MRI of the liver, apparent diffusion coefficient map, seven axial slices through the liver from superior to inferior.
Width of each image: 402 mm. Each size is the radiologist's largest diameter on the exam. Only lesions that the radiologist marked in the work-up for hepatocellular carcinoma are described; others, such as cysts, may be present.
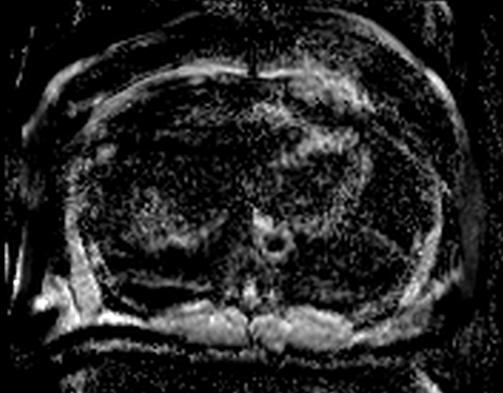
1.
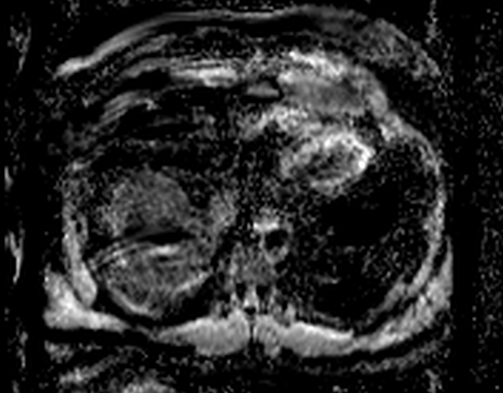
2.
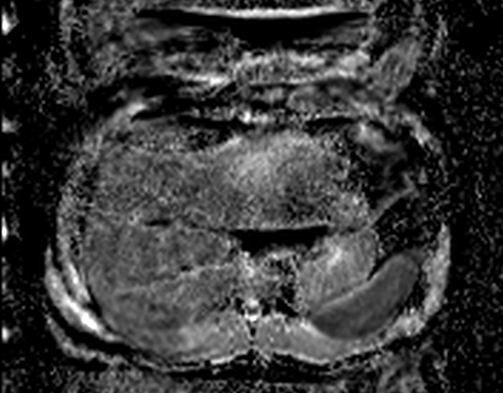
3.
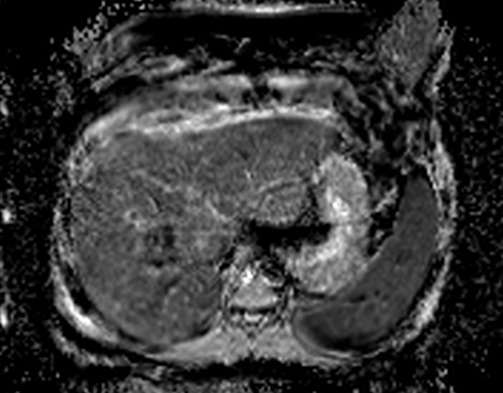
4. A 70 mm segment 1 lesion can be seen on the ADC map.
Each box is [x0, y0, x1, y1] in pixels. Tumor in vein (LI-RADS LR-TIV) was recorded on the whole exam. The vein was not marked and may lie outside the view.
Position of the lesion in segment 1: [176, 215, 238, 262].
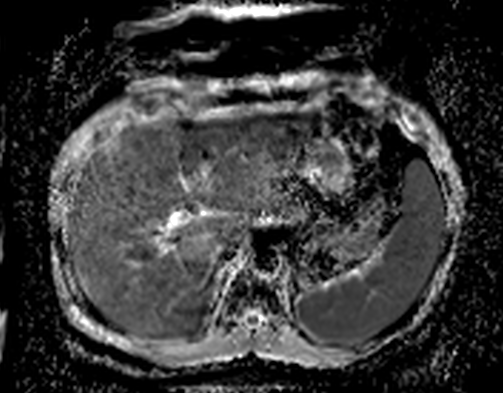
5.
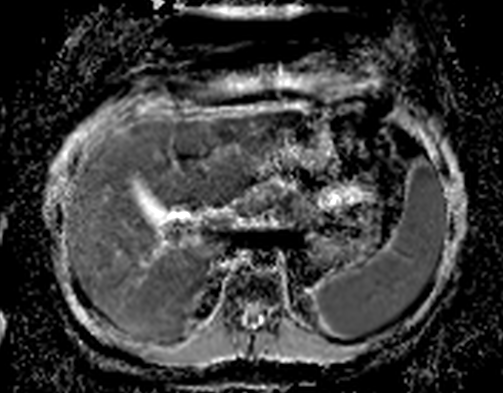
6.
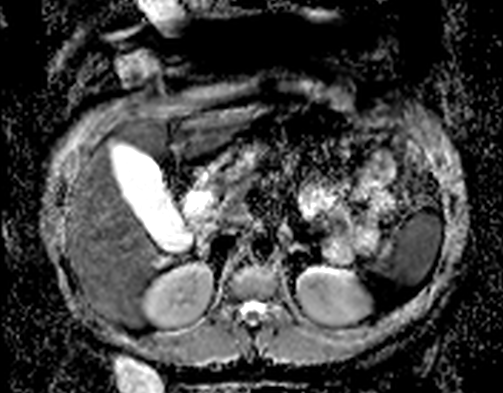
7.
- Findings: The lesion of 19 mm in segment 7 has no correlate on the ADC map. The 22 mm segment 8 lesion cannot be told from the liver on the ADC map. The 24 mm segment 5 lesion cannot be told from the liver on the ADC map.
- Impression: Marked on the whole exam (four): 19 mm segment 7 lesion, LR-5, biopsy-proven HCC; 24 mm segment 5 lesion, LR-3, presumed dysplastic nodule; 70 mm lesion in segment 1, recorded as HCC; 22 mm segment 8 lesion, LR-3, biopsy-proven dysplastic nodule. Multiple tumors, beyond early stage by the Barcelona criteria. The liver is cirrhotic. The radiologist recorded mild cirrhotic distortion.